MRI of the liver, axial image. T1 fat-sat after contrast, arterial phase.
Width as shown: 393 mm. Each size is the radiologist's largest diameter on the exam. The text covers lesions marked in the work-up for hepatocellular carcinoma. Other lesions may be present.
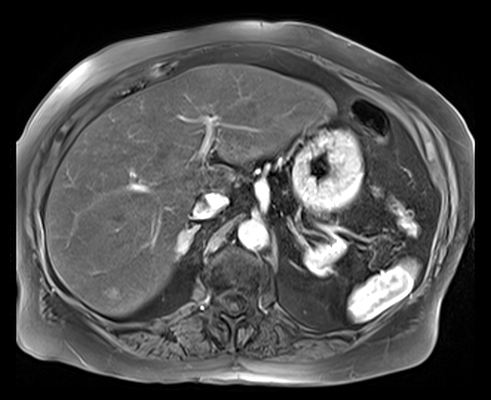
This image shows a 16 mm segment VII lesion. It is hyperenhancing in the arterial phase.
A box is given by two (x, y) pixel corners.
Position of the lesion: (105, 286)-(119, 300). Reading of the full exam: LI-RADS LR-5. HCC by imaging criteria.